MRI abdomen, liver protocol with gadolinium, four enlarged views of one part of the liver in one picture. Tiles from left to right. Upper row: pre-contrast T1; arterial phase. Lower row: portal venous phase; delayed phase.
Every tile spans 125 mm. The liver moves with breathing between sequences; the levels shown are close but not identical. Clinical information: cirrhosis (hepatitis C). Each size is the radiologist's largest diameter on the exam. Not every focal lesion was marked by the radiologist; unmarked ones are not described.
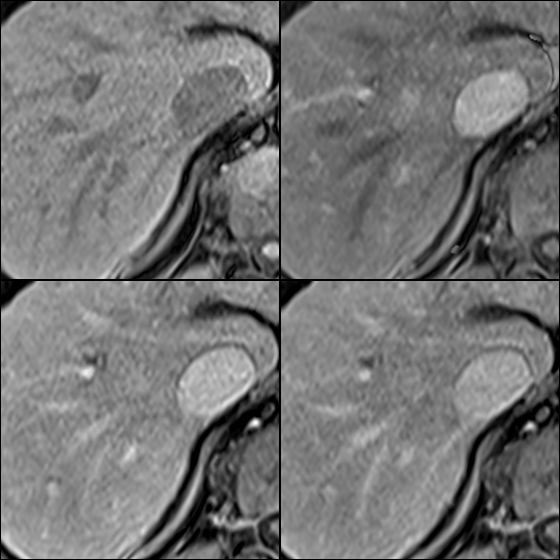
Findings: There is a lesion of 21 mm in segment VI. It shows arterial phase hyperenhancement. It has nearly the same signal as the liver in the portal venous phase. It has nearly the same signal as the liver in the delayed phase. It cannot be told from the liver on pre-contrast T1. The radiologist also recorded an enhancing capsule in the delayed phase. Washout was recorded for this lesion and is subtle at most on these views.
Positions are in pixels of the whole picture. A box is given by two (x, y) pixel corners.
On the portal venous phase tile, the lesion lies within (121, 359)-(154, 396).
Impression: 21 mm segment VI lesion. Major LI-RADS features recorded: arterial phase hyperenhancement, washout and an enhancing capsule. LI-RADS category LR-5 (definitely HCC). Tissue diagnosis: well differentiated HCC.